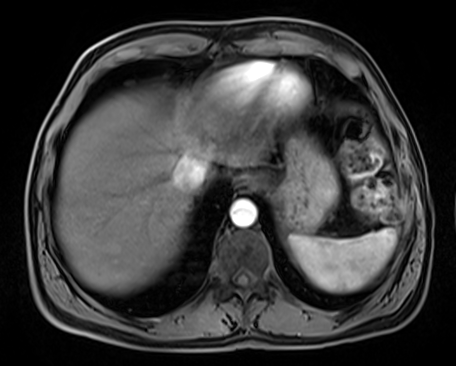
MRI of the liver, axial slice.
Arterial phase T1 with fat suppression.
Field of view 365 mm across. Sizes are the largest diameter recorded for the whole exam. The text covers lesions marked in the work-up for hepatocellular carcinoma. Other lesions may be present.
IMPRESSION: No HCC was found on this exam. No cirrhosis was recorded.
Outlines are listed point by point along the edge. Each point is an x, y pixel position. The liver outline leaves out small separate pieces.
The liver's border passes through (131, 91) (159, 94) (173, 100) (180, 101) (224, 120) (234, 122) (239, 130) (238, 143) (237, 146) (219, 154) (209, 161) (193, 153) (185, 153) (178, 158) (171, 173) (171, 182) (179, 191) (188, 194) (190, 200) (174, 249) (164, 265) (145, 283) (129, 290) (112, 290) (102, 288) (91, 283) (78, 270) (66, 253) (58, 229) (58, 191) (64, 168) (64, 160) (74, 131) (91, 113) (105, 102) (120, 94).